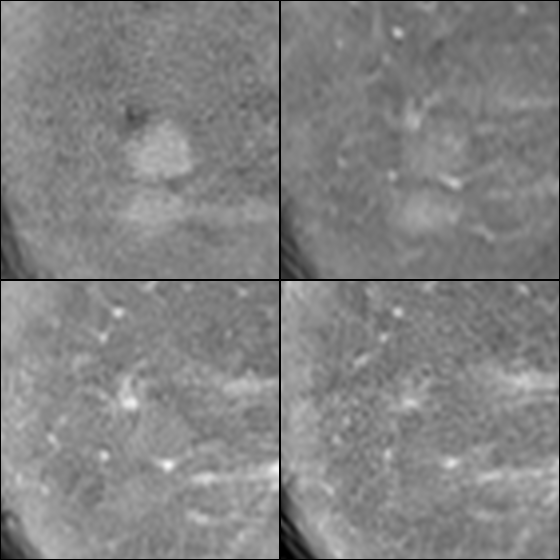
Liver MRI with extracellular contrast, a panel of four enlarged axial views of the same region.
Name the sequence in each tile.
Top row, left to right: pre-contrast T1; arterial phase. Bottom row: portal venous phase; delayed phase.
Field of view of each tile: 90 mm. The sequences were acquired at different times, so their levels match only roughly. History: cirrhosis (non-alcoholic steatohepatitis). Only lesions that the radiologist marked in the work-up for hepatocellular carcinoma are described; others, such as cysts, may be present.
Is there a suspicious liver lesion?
There is a 26 mm nodule in segment VIII. It has high signal on pre-contrast T1. It is brighter than the liver in the arterial phase. It does not wash out in the portal venous phase and shows no capsule. It is not visible in the delayed phase.
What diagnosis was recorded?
26 mm nodule in segment VIII. Major LI-RADS features recorded: arterial phase hyperenhancement. LR-3, intermediate probability of malignancy. The major features alone would give LR-4; the radiologist chose one step lower. Recorded as a presumed dysplastic nodule; not diagnosed as HCC.